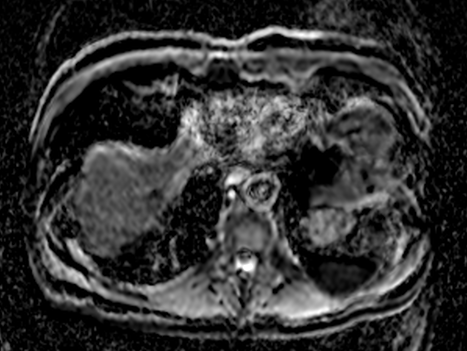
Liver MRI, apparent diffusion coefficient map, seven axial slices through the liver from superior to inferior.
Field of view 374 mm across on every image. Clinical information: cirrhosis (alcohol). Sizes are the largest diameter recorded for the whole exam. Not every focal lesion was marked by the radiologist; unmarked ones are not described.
Image 1
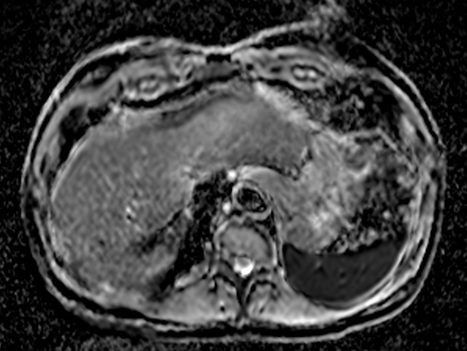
Image 2
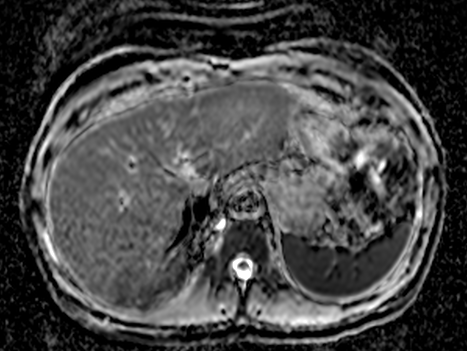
Image 3
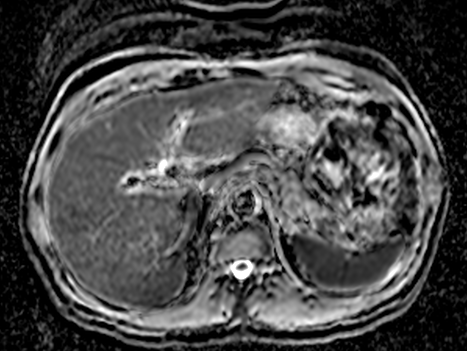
Image 4
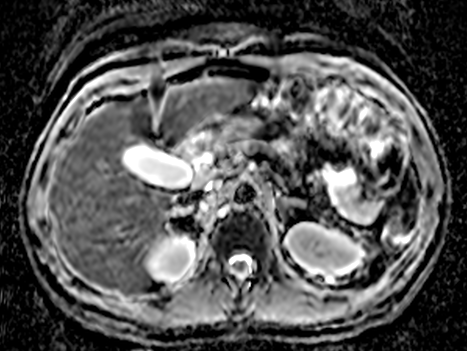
Image 5
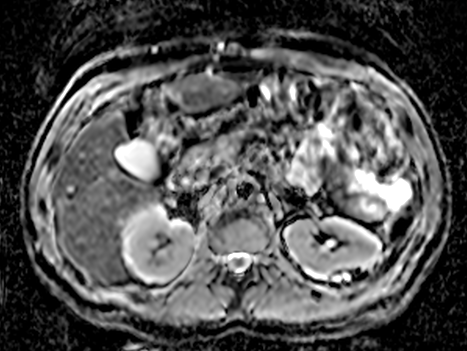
Image 6
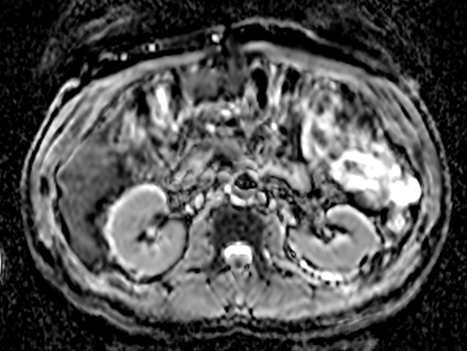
Image 7
Impression: No HCC was found on this exam.